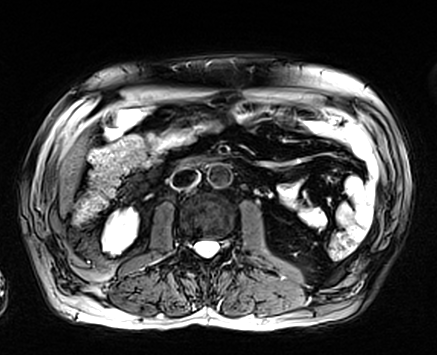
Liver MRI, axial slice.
Fat-suppressed T2.
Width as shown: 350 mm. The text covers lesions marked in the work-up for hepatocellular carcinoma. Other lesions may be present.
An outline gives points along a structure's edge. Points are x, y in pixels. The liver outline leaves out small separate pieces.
The outline of the liver runs through 80,143 83,145 80,175 77,179 77,186 70,208 65,214 63,214 63,211 60,208 61,170 63,162 72,150.